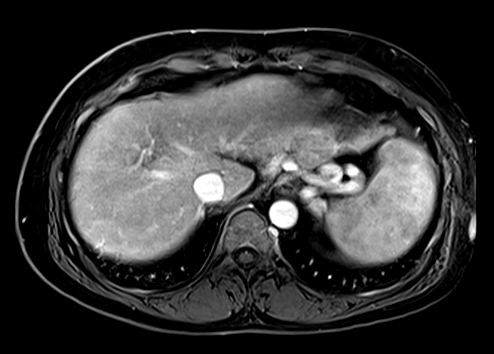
MRI abdomen, liver protocol, axial image.
Fat-suppressed T1, portal venous phase.
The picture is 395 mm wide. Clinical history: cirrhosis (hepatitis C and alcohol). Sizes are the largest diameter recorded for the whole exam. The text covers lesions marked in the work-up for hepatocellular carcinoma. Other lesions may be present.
There is a 37 mm observation in segment 2. It is brighter than the liver in the portal venous phase and has no enhancing capsule. The radiologist also recorded washout in the portal venous phase, which is hard to see on this image. On the whole exam it was read as LI-RADS LR-5. HCC by imaging criteria.